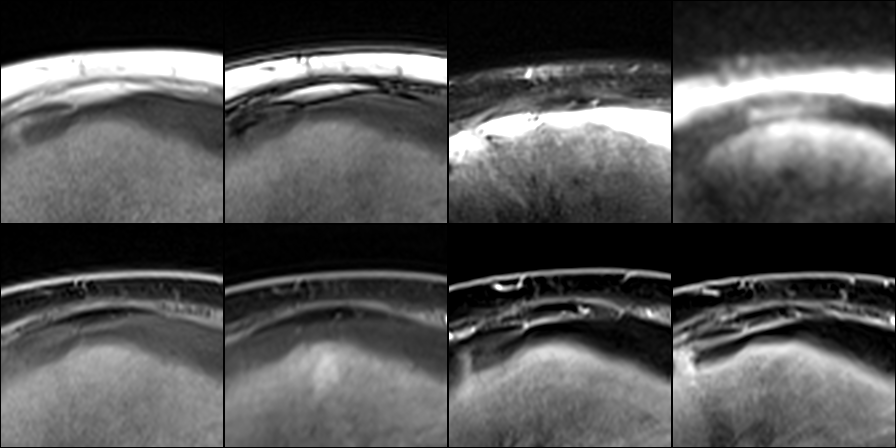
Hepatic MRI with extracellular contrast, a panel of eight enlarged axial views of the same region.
Top row, left to right: in-phase T1; opposed-phase T1; fat-suppressed T2; high-b DWI. Bottom row: pre-contrast T1; arterial phase; portal venous phase; delayed phase.
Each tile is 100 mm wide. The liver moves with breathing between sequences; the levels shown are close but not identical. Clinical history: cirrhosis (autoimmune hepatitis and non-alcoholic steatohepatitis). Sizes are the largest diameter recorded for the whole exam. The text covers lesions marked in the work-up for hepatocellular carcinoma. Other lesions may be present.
An 18 mm nodule in segment 3 is seen. It is brighter than the liver on high b-value diffusion. It shows arterial phase hyperenhancement. It is about isointense to the liver in the portal venous phase and has no enhancing capsule. It is partly darker than the liver in the delayed phase (subtle washout). It is not visible on T2 or on pre-contrast T1.
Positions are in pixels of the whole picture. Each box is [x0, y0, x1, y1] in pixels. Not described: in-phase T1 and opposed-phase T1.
On the delayed phase tile, the nodule lies within [761, 360, 784, 388]. Major LI-RADS features recorded: arterial phase hyperenhancement and washout. LR-5 (definitely HCC). HCC by imaging criteria.